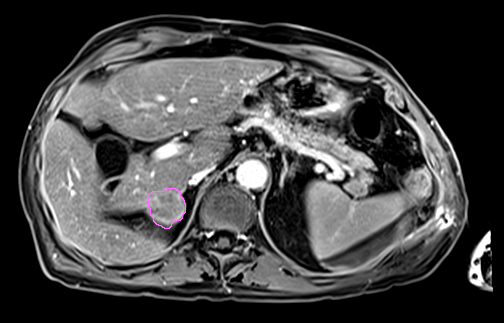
Liver MRI, axial image.
Delayed phase T1 with fat suppression.
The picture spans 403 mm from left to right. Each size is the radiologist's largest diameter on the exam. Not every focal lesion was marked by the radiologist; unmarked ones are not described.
- Findings: This image shows a 3.5 cm lesion in segment VII. It has nearly the same signal as the liver in the delayed phase and has an enhancing capsule. It is cut away from its widest part here. The radiologist also recorded washout in the delayed phase, which is at most subtle on this image.
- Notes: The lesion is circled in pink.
- Impression: Reading of the full exam: LI-RADS category LR-5 (definitely HCC). Biopsy: well differentiated hepatocellular carcinoma.